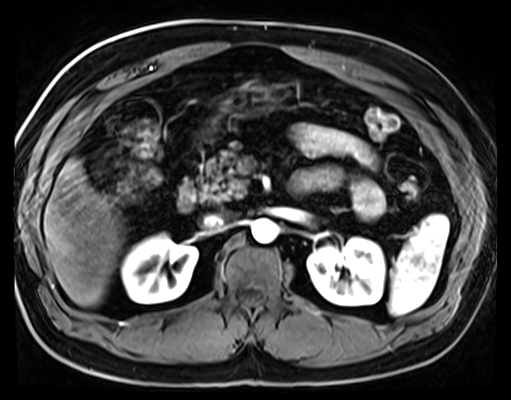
MRI abdomen, liver protocol, transverse image.
Fat-suppressed T1, arterial phase.
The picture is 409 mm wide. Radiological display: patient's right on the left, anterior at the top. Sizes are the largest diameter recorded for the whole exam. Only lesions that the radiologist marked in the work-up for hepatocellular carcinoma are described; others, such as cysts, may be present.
Conclusion: This patient had no HCC. No cirrhosis was recorded.
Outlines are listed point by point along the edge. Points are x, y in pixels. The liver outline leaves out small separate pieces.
The liver's border passes through 71,158 79,159 80,167 86,183 105,199 112,213 118,234 118,254 114,260 104,293 100,302 96,306 80,302 69,292 55,260 45,224 47,209 55,186.